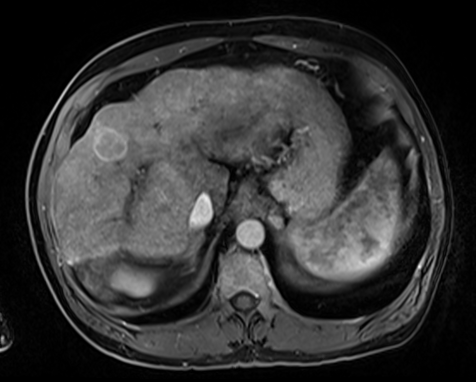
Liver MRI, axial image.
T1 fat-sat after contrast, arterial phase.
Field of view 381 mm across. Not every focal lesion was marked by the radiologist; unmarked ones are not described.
{"findings": "There is a 28 mm segment 8 nodule. It is brighter than the liver in the arterial phase.",
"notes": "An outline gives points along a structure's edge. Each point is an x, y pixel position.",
"position": "Outline of the nodule: 104,126 112,128 125,141 126,150 122,157 116,159 103,159 96,154 94,148 95,134 100,128.", "impression": "With all sequences, the radiologist's category is LR-5 (definitely HCC). Diagnosed as hepatocellular carcinoma on imaging."}